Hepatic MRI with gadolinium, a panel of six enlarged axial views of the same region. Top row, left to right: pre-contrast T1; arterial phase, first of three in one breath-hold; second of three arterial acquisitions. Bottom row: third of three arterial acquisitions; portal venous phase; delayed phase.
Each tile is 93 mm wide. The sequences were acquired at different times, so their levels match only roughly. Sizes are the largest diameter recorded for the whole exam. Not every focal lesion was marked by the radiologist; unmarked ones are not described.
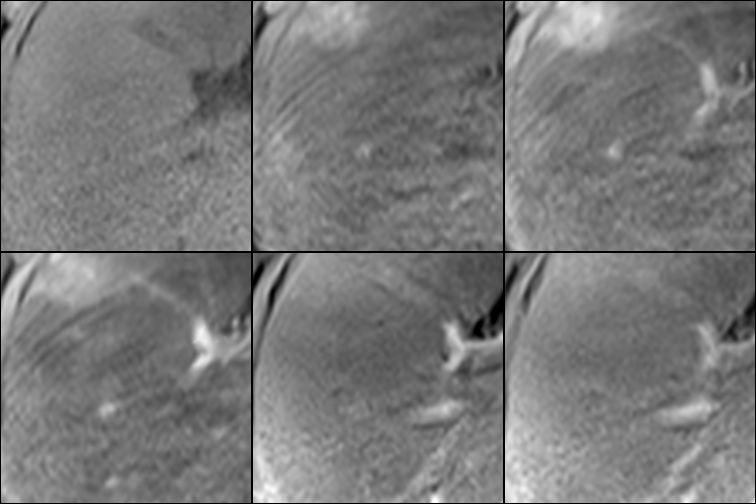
A lesion of 9 mm in segment 8 is seen. It shows arterial phase hyperenhancement. It has nearly the same signal as the liver in the portal venous phase and shows no capsule. It has no correlate on pre-contrast T1 or in the delayed phase. Washout in the portal venous phase was recorded for this lesion and is subtle at most on these views.
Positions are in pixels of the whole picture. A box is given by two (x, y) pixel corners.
On the portal venous phase tile, the 9 mm lesion in segment 8 lies within (349, 401)-(368, 420). Major LI-RADS features recorded: arterial phase hyperenhancement and washout. LR-4, probably HCC. The radiologist's working diagnosis was a dysplastic nodule. Another marked finding is a lesion of 35 mm in segment 8 (LR-5, biopsy-proven HCC).